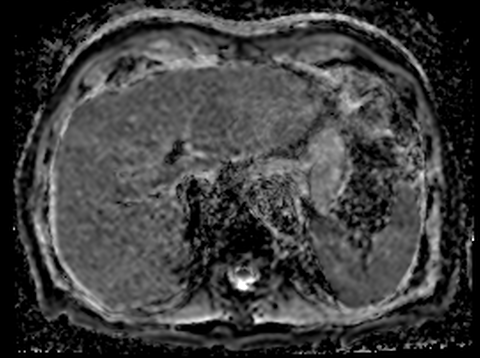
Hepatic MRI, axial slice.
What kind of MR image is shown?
ADC map.
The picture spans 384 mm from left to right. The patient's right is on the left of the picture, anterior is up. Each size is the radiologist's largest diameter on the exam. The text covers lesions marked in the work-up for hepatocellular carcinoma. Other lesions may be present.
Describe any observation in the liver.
This patient had no HCC. Known cirrhosis.